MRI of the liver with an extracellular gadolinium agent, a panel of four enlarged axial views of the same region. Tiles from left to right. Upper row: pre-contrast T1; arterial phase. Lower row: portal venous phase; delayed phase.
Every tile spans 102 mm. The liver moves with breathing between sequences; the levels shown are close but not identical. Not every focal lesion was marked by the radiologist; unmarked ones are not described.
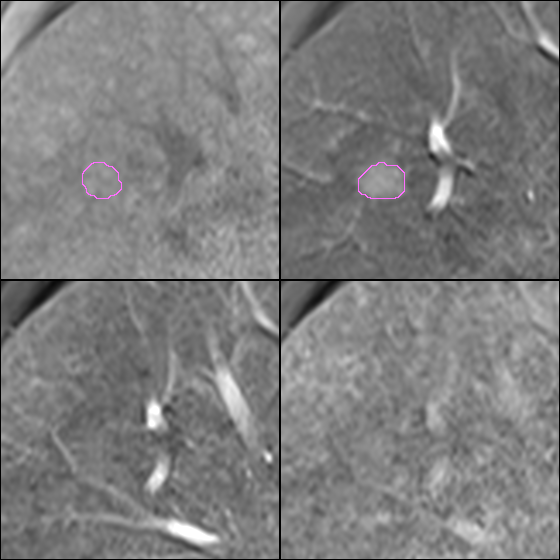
FINDINGS: There is a lesion of 17 mm in segment VIII. It is about isointense to the liver on pre-contrast T1. It is hyperenhancing in the arterial phase. It cannot be told from the liver in the portal venous phase or in the delayed phase.
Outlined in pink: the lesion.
Summary: 17 mm segment VIII lesion. Major features: arterial phase hyperenhancement. LI-RADS category LR-3 (intermediate probability of malignancy). Recorded as a presumed dysplastic nodule; not diagnosed as HCC.